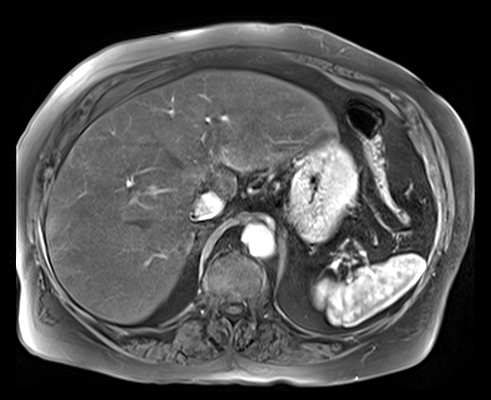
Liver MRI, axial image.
Arterial phase T1 with fat suppression.
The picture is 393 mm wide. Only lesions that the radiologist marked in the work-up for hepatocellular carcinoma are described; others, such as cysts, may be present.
This image shows a lesion of 1.3 cm in segment 8. It shows arterial phase hyperenhancement. There is a 1.2 cm segment 6 lesion. It has nearly the same signal as the liver in the arterial phase. Arterial phase hyperenhancement was recorded for this lesion but is not obvious on this image.
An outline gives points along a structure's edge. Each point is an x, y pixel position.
Outline of the lesion in segment 8: (153, 185) (156, 188) (156, 196) (153, 196) (150, 192) (150, 188). Outline of the lesion in segment 6: (181, 245) (183, 245) (186, 251) (185, 257) (181, 255) (181, 252) (178, 249) (178, 246). Whole exam. The lesion in segment 8: LR-5, HCC by imaging. The lesion in segment 6: LR-5, HCC by imaging.